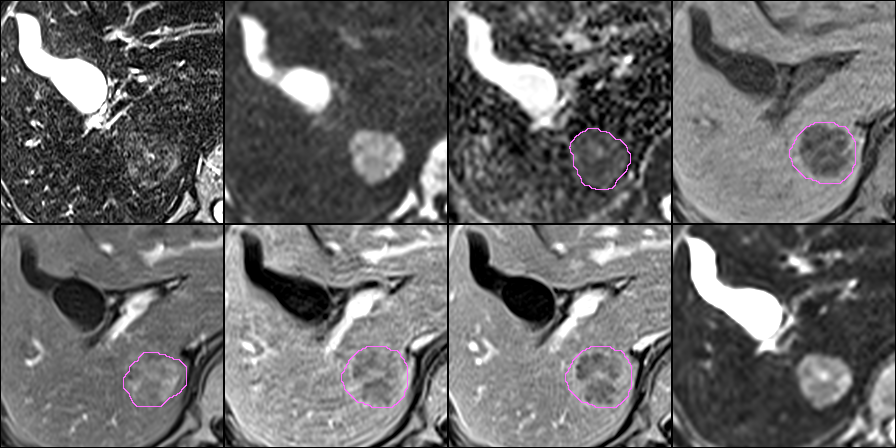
MRI abdomen, liver protocol with extracellular contrast, eight enlarged views of one part of the liver in one picture.
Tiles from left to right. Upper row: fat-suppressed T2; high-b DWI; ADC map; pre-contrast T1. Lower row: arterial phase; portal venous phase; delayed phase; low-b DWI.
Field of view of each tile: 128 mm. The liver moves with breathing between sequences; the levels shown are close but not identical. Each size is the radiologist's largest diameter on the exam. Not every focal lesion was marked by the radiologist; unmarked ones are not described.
Reading: There is a 35 mm segment VII lesion. It has a higher ADC than the liver. It has low signal on pre-contrast T1. It enhances more than the liver in the arterial phase. It washes out in the portal venous phase and is bordered by an enhancing capsule. It washes out in the delayed phase.
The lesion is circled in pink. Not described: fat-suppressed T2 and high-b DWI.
Summary: Lesion of 35 mm in segment VII. Further features on the exam: fat in the lesion. LI-RADS LR-5. Biopsy showed well differentiated hepatocellular carcinoma.